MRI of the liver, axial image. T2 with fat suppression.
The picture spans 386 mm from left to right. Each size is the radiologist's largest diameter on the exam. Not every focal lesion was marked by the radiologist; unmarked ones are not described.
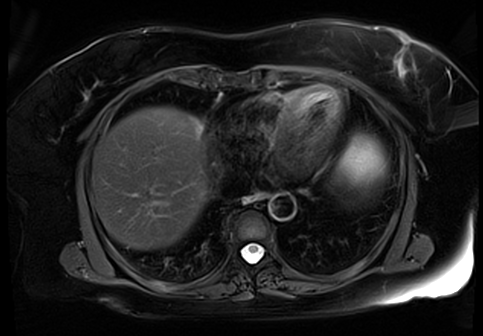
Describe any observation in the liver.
No hepatocellular carcinoma was diagnosed in this patient. Chronic liver disease without cirrhosis.
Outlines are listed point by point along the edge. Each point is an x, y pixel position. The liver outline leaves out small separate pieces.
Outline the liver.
The outline of the liver runs through 150,107 168,107 179,110 190,115 198,123 199,142 204,152 205,165 207,167 208,188 204,203 199,209 198,215 177,239 162,245 136,246 117,237 106,225 98,208 97,193 95,190 95,165 97,162 98,150 106,137 130,116 136,115.